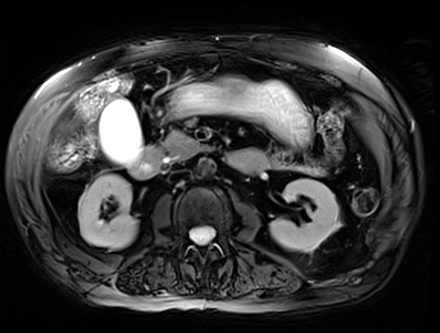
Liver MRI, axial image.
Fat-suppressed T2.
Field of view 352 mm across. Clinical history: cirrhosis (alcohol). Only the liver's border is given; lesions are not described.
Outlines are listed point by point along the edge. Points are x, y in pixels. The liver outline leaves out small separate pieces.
The outline of the liver runs through 223,78 231,78 254,86 249,91 237,94 220,83 220,80.